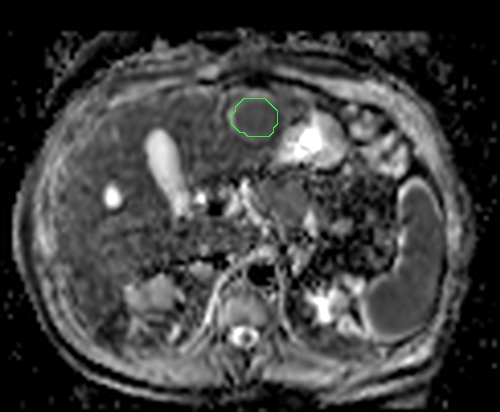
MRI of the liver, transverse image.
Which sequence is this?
ADC map.
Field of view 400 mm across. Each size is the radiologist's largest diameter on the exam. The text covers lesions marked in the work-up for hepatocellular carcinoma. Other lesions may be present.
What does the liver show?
There is a 42 mm segment 3 observation. It is visible on the ADC map.
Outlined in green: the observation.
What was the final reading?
On the whole exam it was read as LI-RADS LR-5. HCC by imaging criteria.